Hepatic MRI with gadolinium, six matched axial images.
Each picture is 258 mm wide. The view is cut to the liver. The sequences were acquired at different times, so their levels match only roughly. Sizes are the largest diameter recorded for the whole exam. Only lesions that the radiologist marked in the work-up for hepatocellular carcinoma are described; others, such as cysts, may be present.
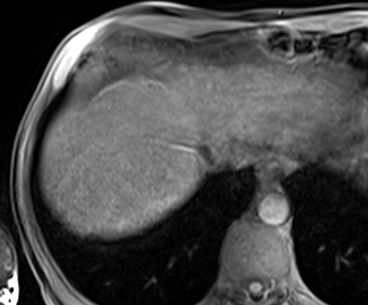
1. Pre-contrast T1 with fat suppression.
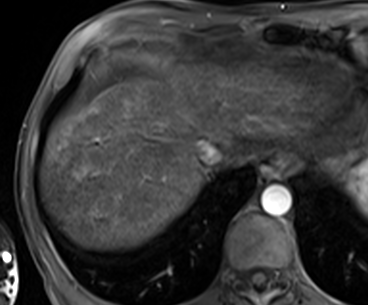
2. T1 fat-sat after contrast, arterial phase.
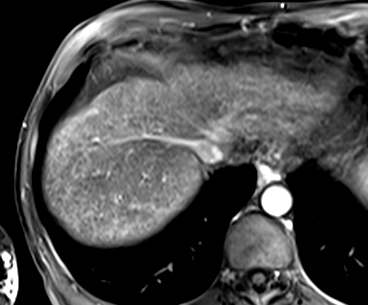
3. Fat-suppressed T1, portal venous phase.
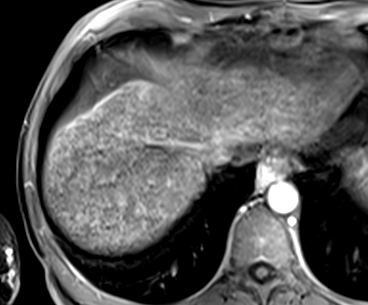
4. T1 fat-sat after contrast, delayed phase.
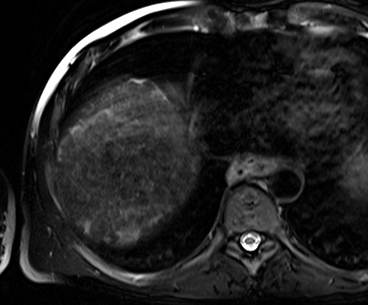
5. T2 fat-sat.
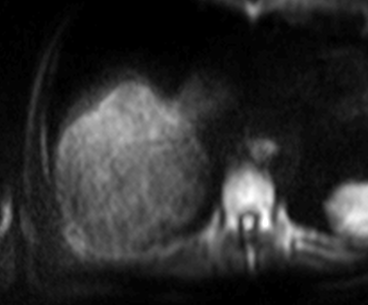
6. Diffusion-weighted, high b-value, b600.
IMPRESSION: No hepatocellular carcinoma was diagnosed in this patient. Known cirrhosis.